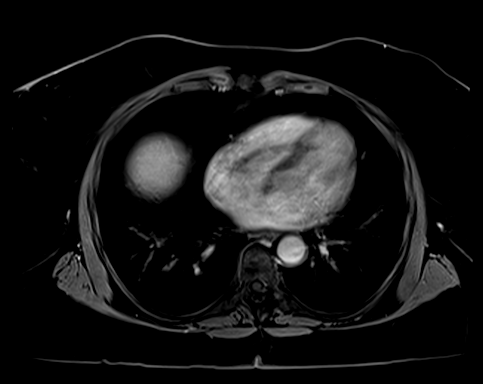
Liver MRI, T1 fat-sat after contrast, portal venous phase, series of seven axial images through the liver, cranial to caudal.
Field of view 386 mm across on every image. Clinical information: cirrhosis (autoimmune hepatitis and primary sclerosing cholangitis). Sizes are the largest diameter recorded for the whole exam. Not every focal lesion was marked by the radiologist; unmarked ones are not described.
1.
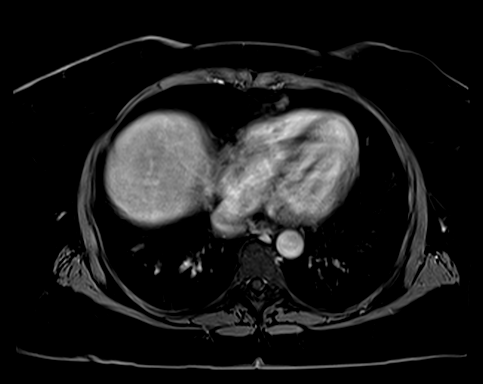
2.
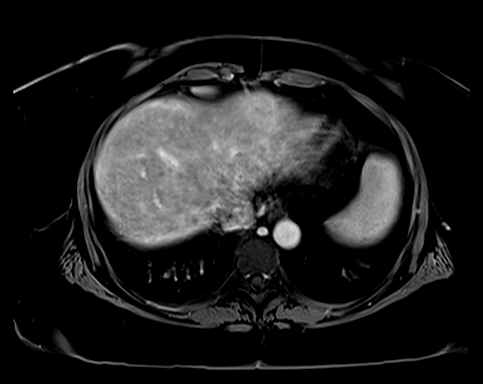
3.
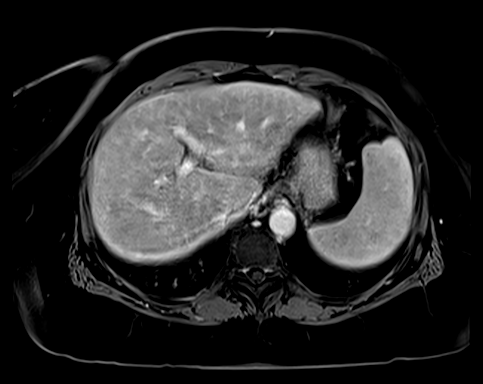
4.
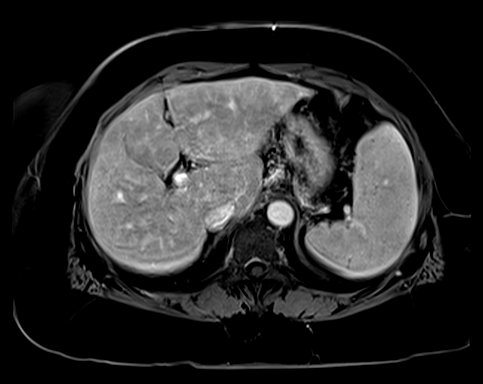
5.
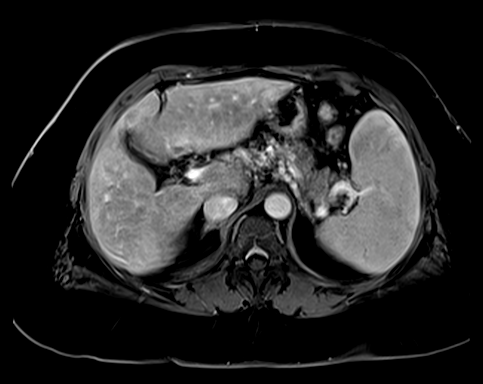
6.
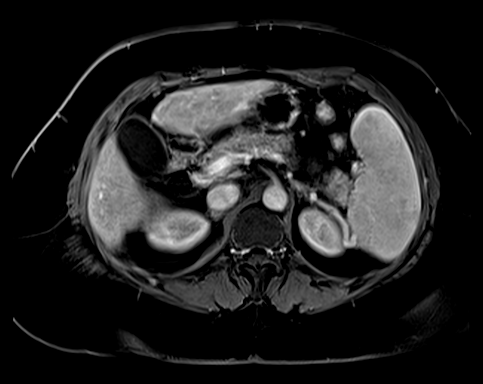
7.
This patient had no HCC.